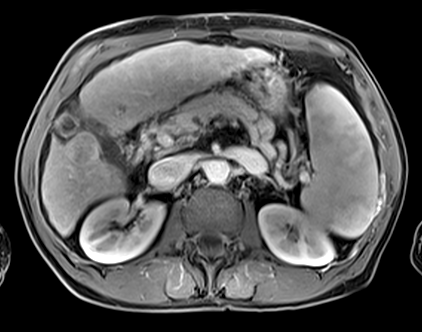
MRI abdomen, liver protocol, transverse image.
Portal venous phase T1 with fat suppression.
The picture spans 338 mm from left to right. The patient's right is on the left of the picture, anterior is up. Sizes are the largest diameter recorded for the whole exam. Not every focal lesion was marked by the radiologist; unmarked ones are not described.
There is a 29 mm segment 5 nodule. It is partly darker than the liver in the portal venous phase (subtle washout) and has an enhancing capsule.
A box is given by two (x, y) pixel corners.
Bounding box of the nodule: (68, 132)-(98, 168). With all sequences, the radiologist's category is LR-5, definitely HCC. Biopsy showed well differentiated hepatocellular carcinoma.